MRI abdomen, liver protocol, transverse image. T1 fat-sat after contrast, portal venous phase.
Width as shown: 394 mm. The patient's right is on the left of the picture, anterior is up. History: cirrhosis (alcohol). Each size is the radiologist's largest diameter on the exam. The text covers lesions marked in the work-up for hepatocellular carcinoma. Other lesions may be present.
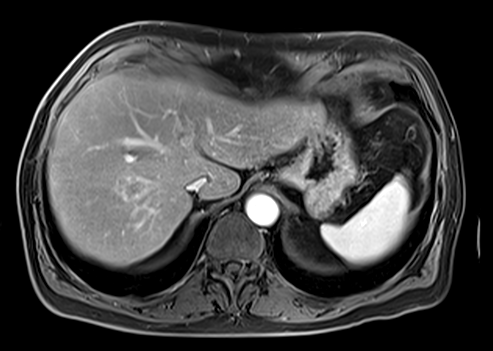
3.0 cm segment VII observation. It has nearly the same signal as the liver in the portal venous phase and has an enhancing capsule. The radiologist also recorded washout in the portal venous phase, which is at most subtle on this image.
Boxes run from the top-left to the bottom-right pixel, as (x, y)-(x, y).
The observation lies within (116, 179)-(146, 201). With all sequences, the radiologist's category is LR-5 (definitely HCC). Biopsy showed poorly differentiated hepatocellular carcinoma.